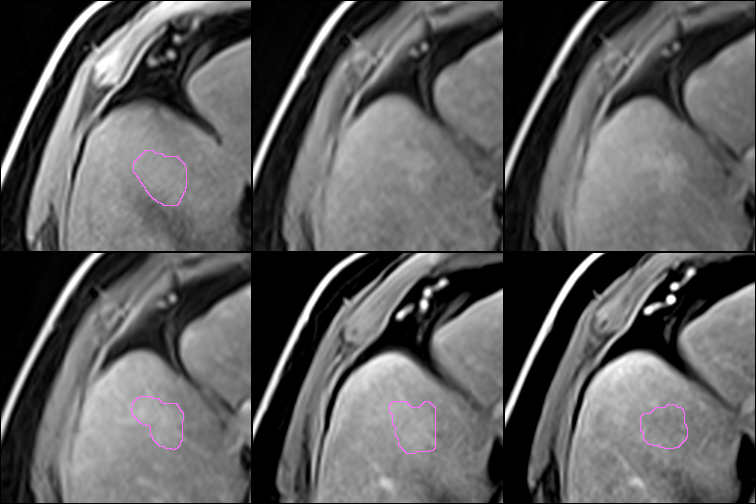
MRI of the liver with gadolinium, a panel of six enlarged axial views of the same region.
Tiles from left to right. Upper row: pre-contrast T1; first of three arterial acquisitions; arterial phase, second of three in one breath-hold. Lower row: third of three arterial acquisitions; portal venous phase; delayed phase.
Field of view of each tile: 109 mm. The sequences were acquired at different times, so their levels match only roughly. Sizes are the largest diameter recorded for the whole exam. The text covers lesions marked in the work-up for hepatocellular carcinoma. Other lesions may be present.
{"findings": "There is a 32 mm lesion in segment 4. It is visible on pre-contrast T1. It is brighter than the liver in the arterial phase. It stays brighter than the liver in the portal venous phase (no washout). It shows subtle washout in the delayed phase. An enhancing capsule in the delayed phase was recorded for this lesion.",
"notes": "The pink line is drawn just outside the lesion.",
"impression": "Lesion of 32 mm in segment 4. LR-5, definitely HCC. Diagnosed as hepatocellular carcinoma on imaging."}